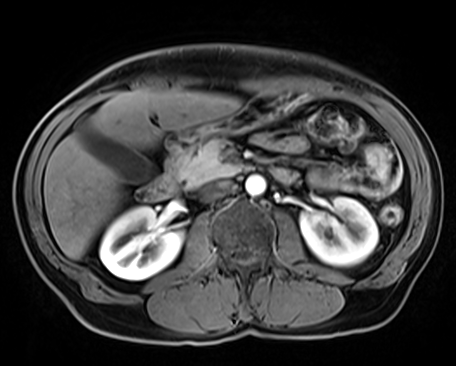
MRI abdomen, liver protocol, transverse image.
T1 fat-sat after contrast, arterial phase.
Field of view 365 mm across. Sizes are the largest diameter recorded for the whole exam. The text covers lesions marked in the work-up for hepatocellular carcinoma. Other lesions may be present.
Summary: No HCC was found on this exam. Chronic liver disease without cirrhosis.
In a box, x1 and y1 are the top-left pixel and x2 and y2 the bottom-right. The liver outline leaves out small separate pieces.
Bounding box of the liver: x1=46 y1=139 x2=123 y2=258. Another part of it: x1=96 y1=92 x2=240 y2=146.